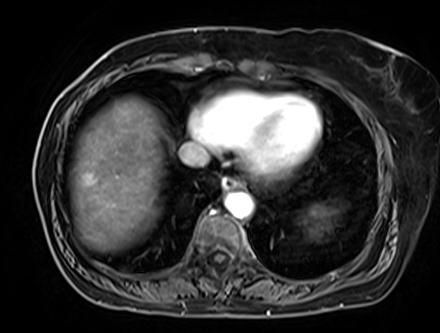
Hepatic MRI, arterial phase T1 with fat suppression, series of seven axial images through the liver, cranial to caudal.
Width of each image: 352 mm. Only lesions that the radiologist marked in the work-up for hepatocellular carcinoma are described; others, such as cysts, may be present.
Image 1: A lesion of 14 mm in segment 7 is hyperenhancing in the arterial phase.
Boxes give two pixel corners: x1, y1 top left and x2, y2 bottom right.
The 14 mm lesion in segment 7 lies within x1=83 y1=173 x2=96 y2=185.
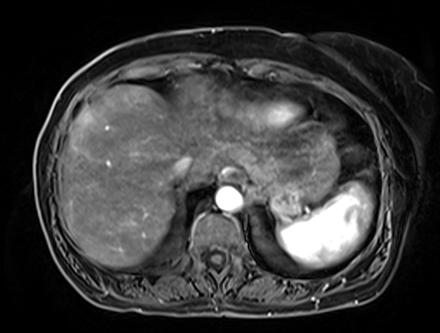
Image 2
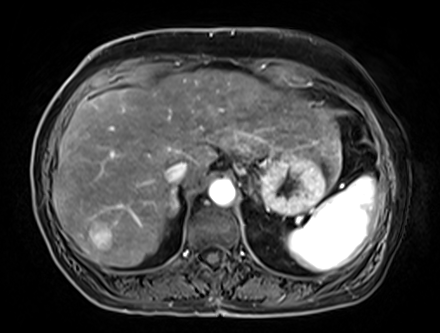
Image 3: A 30 mm segment 7 lesion shows arterial phase hyperenhancement. Position of the 30 mm lesion in segment 7: x1=89 y1=221 x2=111 y2=250.
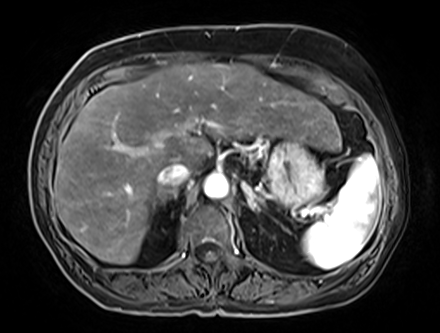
Image 4
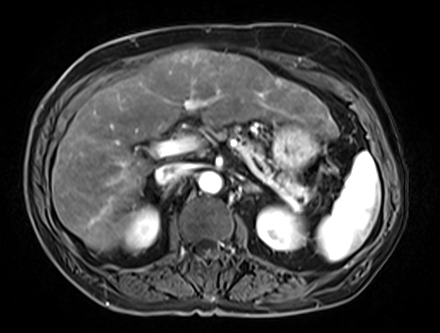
Image 5
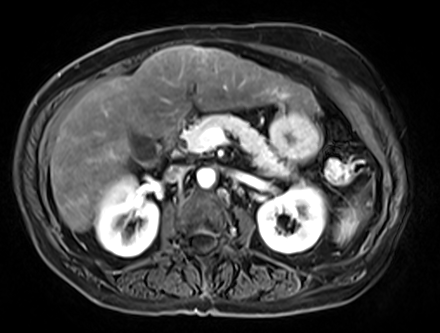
Image 6
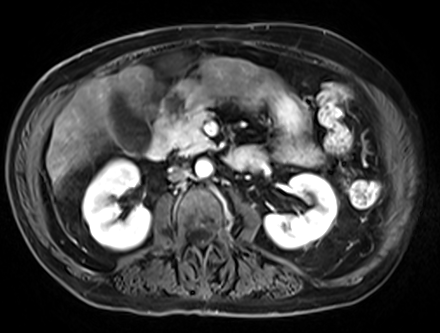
Image 7
Marked on the whole exam (two): 30 mm segment 7 lesion, LR-5, HCC by imaging; lesion of 14 mm in segment 7, LR-5, HCC by imaging. Multiple tumors, early stage by the Barcelona criteria. The liver is cirrhotic. Background liver as recorded for the exam: moderate cirrhotic distortion.